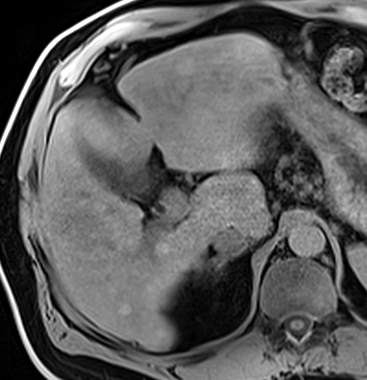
MRI of the liver with gadolinium, seven axial images at one level of the liver.
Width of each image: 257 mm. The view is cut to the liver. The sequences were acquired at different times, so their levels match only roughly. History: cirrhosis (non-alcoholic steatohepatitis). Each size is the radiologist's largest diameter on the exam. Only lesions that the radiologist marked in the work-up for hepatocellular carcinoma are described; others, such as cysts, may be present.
1. Unenhanced T1 fat-sat. A 32 mm mass in segment IV can be seen on pre-contrast T1.
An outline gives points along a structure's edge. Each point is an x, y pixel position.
The outline of the mass runs through 90,120 101,121 115,133 117,150 113,157 109,157 105,153 99,153 87,144 85,140 85,123.
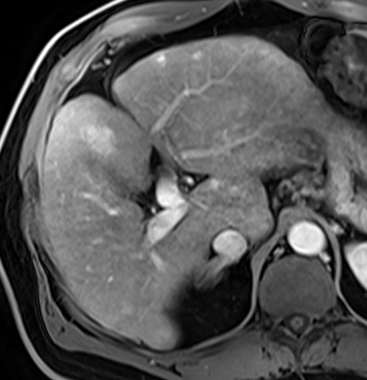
2. Fat-suppressed T1, arterial phase. The mass shows arterial phase hyperenhancement. Outline of the mass: 84,127 106,127 112,130 114,148 107,159 99,159 89,144 82,138 82,129.
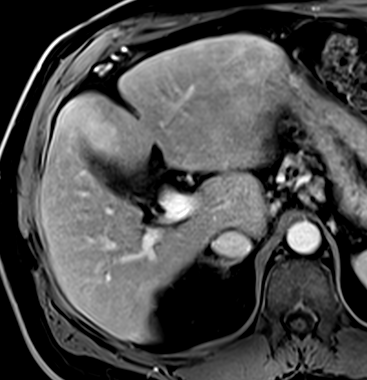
3. Portal venous phase T1 with fat suppression. The mass stays brighter than the liver in the portal venous phase (no washout). Outline of the mass: 99,121 110,123 116,131 116,138 118,140 117,153 108,153 102,149 95,149 86,138 84,134 86,125 95,125.
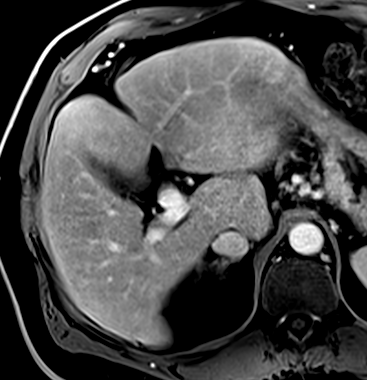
4. T1 fat-sat after contrast, delayed phase. The mass is about isointense to the liver in the delayed phase and has an enhancing capsule. The outline of the mass runs through 100,125 106,125 112,131 114,137 120,142 120,148 114,152 103,152 97,148 94,150 88,144 93,132.
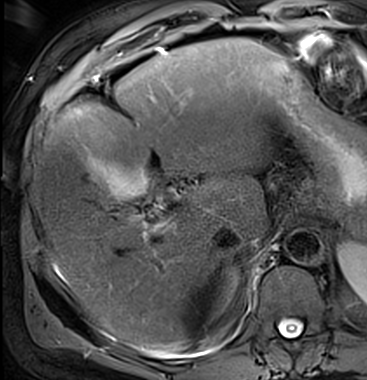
5. Fat-suppressed T2. The mass is slightly brighter than the liver on T2. The outline of the mass runs through 89,117 100,119 113,126 122,143 120,149 116,153 109,153 100,149 88,135.
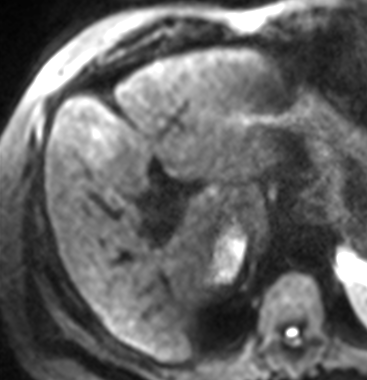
6. DWI at high b-value (b = 800). The mass is slightly brighter than the liver on high b-value diffusion. Outline of the mass: 92,124 113,126 120,146 120,152 113,159 104,157 93,145 93,137 91,135.
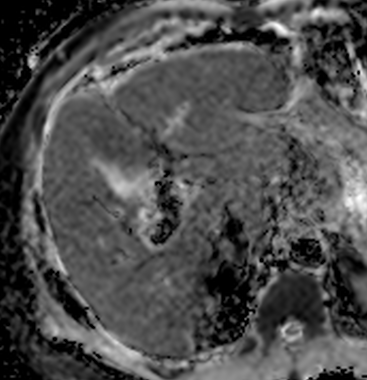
7. Apparent diffusion coefficient map. The mass has a lower ADC than the liver. The outline of the mass runs through 94,126 100,126 107,131 114,148 113,159 111,157 102,157 91,141 87,133 89,129.
Washout in the delayed phase was recorded for this lesion and is subtle at most on these images. LR-5, definitely HCC. Diagnosed as hepatocellular carcinoma on imaging.